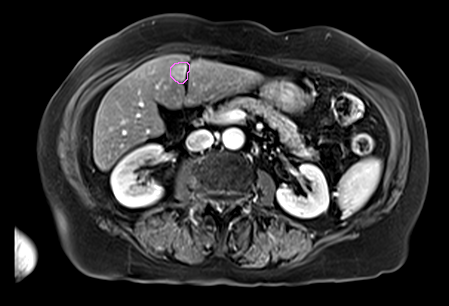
MRI of the liver, axial image.
T1 fat-sat after contrast, portal venous phase.
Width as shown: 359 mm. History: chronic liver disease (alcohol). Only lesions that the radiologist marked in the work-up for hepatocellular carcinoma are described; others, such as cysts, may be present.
- Findings: 14 mm segment IV lesion. It is brighter than the liver in the portal venous phase and is bordered by an enhancing capsule. Washout in the portal venous phase was recorded for this lesion but is not obvious on this image.
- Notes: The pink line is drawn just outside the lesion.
- Impression: On the whole exam it was read as LR-5 (definitely HCC). Biopsy showed well differentiated hepatocellular carcinoma.